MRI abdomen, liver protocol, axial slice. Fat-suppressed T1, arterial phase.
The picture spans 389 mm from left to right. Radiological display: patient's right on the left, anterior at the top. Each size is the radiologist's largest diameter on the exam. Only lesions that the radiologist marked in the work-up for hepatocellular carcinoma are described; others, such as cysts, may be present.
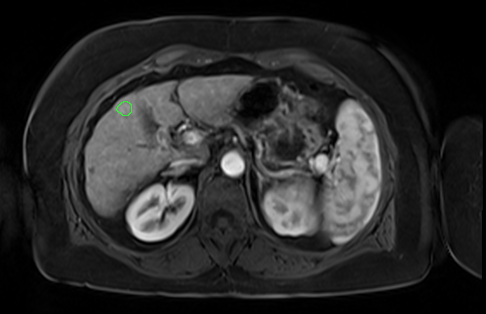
There is an observation of 13 mm in segment V. It is hyperenhancing in the arterial phase. It is cut away from its widest part here.
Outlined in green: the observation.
With all sequences, the radiologist's category is LR-4 (probably HCC). Tissue diagnosis: well differentiated HCC.